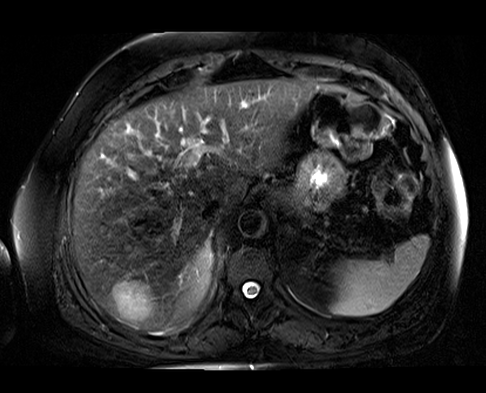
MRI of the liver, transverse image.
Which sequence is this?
T2 fat-sat.
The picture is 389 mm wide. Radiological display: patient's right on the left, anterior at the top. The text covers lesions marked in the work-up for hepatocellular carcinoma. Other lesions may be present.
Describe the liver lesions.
This image shows a lesion of 5.0 cm in segments 6 and 7. It is brighter than the liver on T2.
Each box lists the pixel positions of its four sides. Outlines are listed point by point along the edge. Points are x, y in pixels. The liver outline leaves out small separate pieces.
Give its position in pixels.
The lesion lies within left=114, top=279, right=154, bottom=321.
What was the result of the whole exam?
Reading of the full exam: LI-RADS LR-5. Diagnosed as hepatocellular carcinoma on imaging.
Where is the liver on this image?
The liver's border passes through (251, 82) (297, 82) (314, 84) (317, 88) (298, 110) (297, 114) (286, 128) (276, 159) (270, 167) (254, 173) (241, 171) (238, 174) (238, 177) (243, 184) (243, 189) (235, 201) (221, 207) (217, 201) (213, 200) (205, 204) (201, 209) (200, 218) (205, 220) (209, 225) (210, 266) (207, 285) (193, 311) (184, 319) (159, 327) (140, 326) (118, 318) (106, 310) (96, 299) (90, 288) (85, 269) (81, 263) (78, 250) (76, 248) (76, 201) (78, 199) (82, 168) (89, 152) (101, 134) (116, 120) (137, 108) (190, 91).